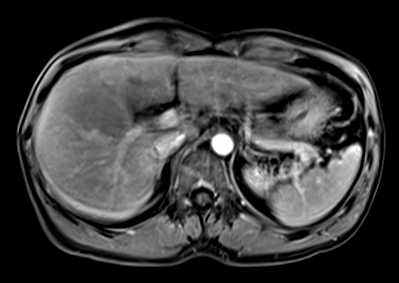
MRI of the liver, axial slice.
T1 fat-sat after contrast, delayed phase.
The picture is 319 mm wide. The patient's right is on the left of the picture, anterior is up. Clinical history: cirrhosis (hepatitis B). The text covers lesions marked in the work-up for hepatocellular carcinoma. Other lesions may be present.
{"findings": "This image shows an 18 mm lesion in segment 3. It washes out in the delayed phase. The radiologist also recorded an enhancing capsule in the delayed phase.",
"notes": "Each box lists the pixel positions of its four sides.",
"position": "Bounding box of the lesion: left=211, top=90, right=229, bottom=107.", "impression": "Reading of the full exam: LR-5 (definitely HCC). Biopsy showed moderately differentiated hepatocellular carcinoma."}